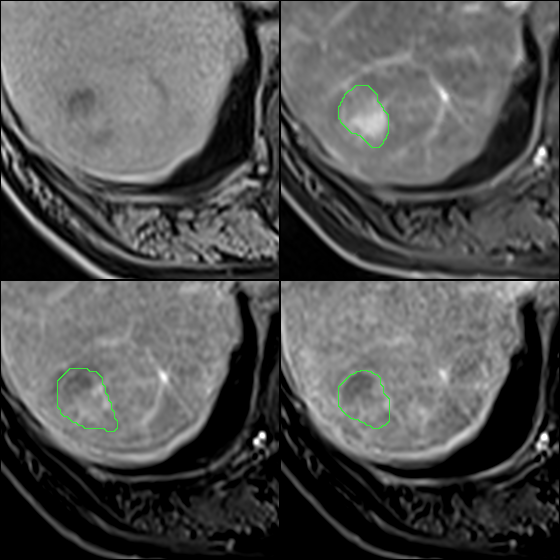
MRI abdomen, liver protocol with gadolinium, four enlarged views of one part of the liver in one picture.
Tiles from left to right. Upper row: pre-contrast T1; arterial phase. Lower row: portal venous phase; delayed phase.
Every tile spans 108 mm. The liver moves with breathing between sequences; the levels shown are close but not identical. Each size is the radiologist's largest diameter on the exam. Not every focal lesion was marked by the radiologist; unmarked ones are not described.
FINDINGS: There is a 30 mm segment 7 observation. It shows arterial phase hyperenhancement. It shows washout in the portal venous phase. It shows washout in the delayed phase. An enhancing capsule was recorded for this lesion.
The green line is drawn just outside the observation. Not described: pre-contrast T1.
Conclusion: 30 mm segment 7 observation. Further features on the exam: fat in the lesion. LI-RADS category LR-5 (definitely HCC). HCC by imaging criteria.